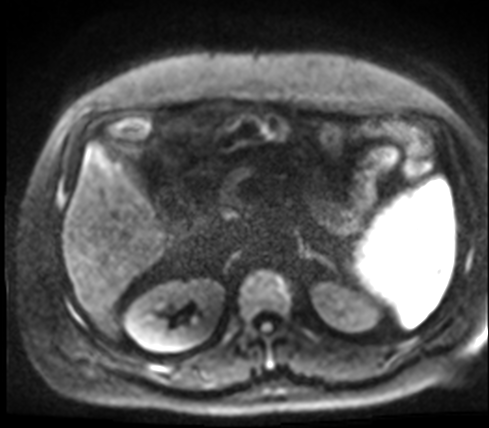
MRI abdomen, liver protocol, axial image.
Diffusion-weighted, high b-value, b800.
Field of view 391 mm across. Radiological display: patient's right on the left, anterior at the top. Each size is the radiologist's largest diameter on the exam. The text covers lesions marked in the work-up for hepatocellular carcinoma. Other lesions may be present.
No hepatocellular carcinoma was diagnosed in this patient. Background: cirrhosis.